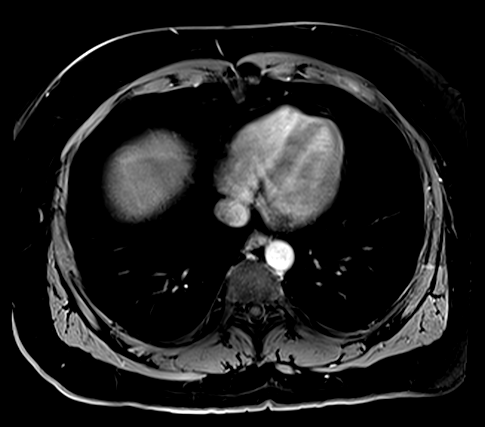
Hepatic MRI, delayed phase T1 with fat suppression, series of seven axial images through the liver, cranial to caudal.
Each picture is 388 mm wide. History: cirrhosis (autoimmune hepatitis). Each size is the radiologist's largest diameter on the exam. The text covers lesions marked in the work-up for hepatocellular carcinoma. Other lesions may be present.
(1/7)
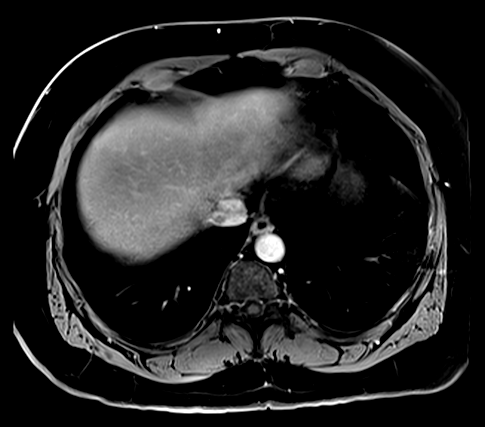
(2/7)
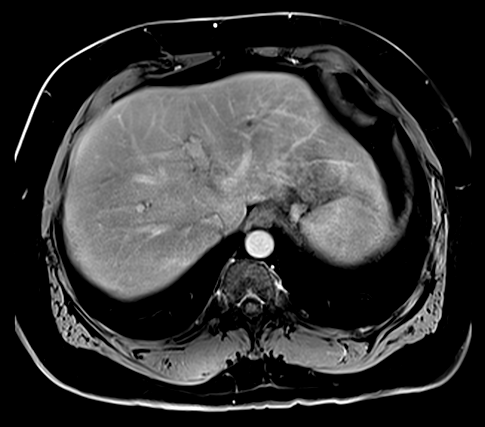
(3/7)
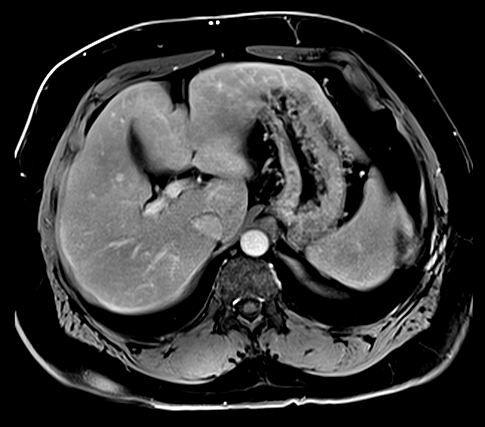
(4/7)
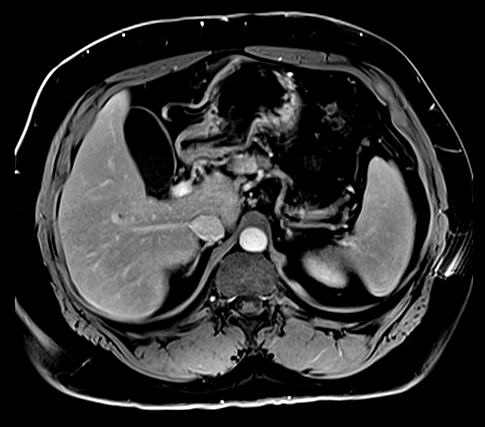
(5/7)
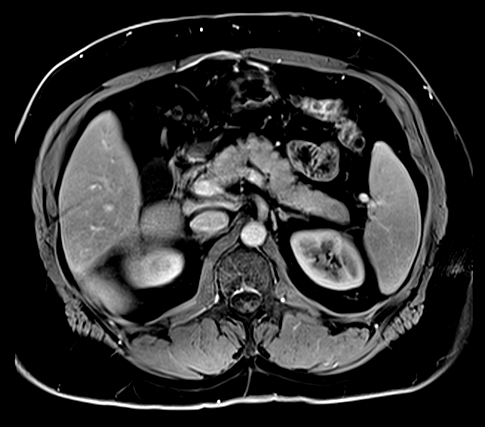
(6/7)
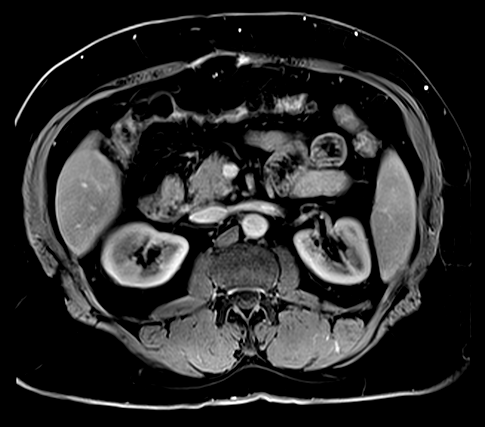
(7/7)
No HCC was found on this exam.